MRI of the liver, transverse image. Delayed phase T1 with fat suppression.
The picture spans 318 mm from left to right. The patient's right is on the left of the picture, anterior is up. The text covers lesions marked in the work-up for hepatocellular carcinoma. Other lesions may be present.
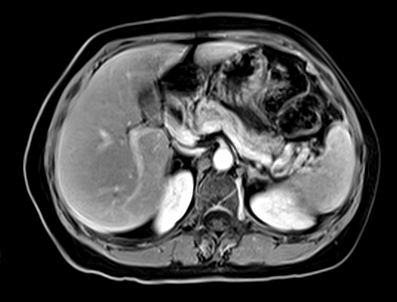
Findings: There is a 14 mm lesion in segment VI. It shows washout in the delayed phase. This slice passes off its center.
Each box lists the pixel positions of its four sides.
Bounding box of the lesion: left=112, top=190, right=120, bottom=197.